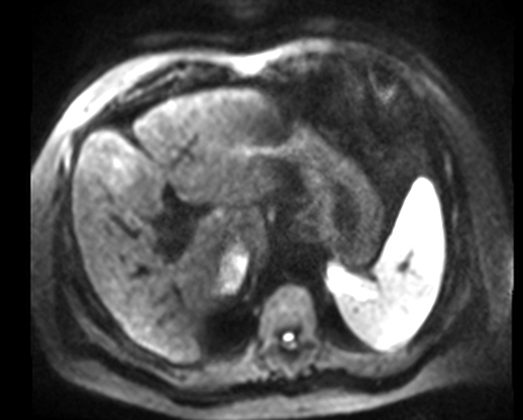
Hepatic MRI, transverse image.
DWI at high b-value, b800.
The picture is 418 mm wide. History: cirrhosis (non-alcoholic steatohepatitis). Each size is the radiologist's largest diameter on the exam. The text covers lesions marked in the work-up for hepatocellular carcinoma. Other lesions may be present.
There is a 3.2 cm segment IV observation. It is mildly hyperintense on high b-value diffusion.
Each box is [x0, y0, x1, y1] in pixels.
Bounding box of the observation: [113, 155, 138, 185]. Reading of the full exam: LR-5 (definitely HCC). HCC by imaging criteria.